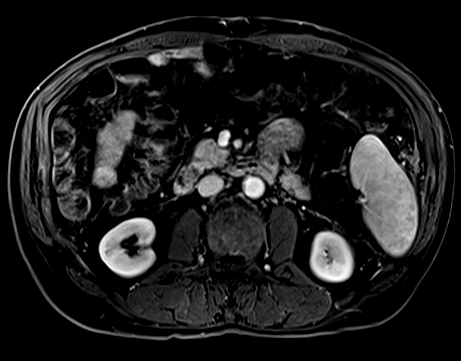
Liver MRI, axial image.
T1 fat-sat after contrast, portal venous phase.
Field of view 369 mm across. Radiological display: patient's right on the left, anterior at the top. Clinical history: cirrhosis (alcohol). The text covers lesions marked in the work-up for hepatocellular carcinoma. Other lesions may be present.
{"findings": "Lesion of 2.3 cm in segment 6. It has nearly the same signal as the liver in the portal venous phase. The radiologist also recorded an enhancing capsule in the portal venous phase. Washout in the portal venous phase was recorded for this lesion and is subtle at most on this image.",
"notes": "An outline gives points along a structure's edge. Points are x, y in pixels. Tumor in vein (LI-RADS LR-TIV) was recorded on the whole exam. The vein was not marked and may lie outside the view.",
"position": "The outline of the lesion runs through (99, 169) (113, 170) (113, 175) (116, 176) (116, 182) (113, 182) (104, 187) (99, 187) (95, 184) (93, 175) (96, 170).", "impression": "Recorded diagnosis: HCC."}